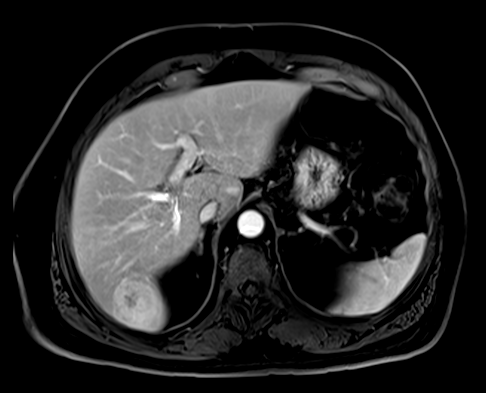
MRI abdomen, liver protocol, axial slice.
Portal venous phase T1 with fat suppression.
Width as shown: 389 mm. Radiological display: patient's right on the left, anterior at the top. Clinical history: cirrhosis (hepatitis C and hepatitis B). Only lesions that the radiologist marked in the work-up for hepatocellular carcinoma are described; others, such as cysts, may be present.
- Findings: There is an observation of 50 mm in segments 6 and 7. It remains hyperintense to the liver in the portal venous phase without washout. The radiologist also recorded an enhancing capsule in the portal venous phase. There is a 14 mm segment 1 observation. It stays brighter than the liver in the portal venous phase (no washout) and shows no capsule.
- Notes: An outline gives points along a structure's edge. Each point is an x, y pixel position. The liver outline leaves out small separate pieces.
- Position: Outline of the observation in segments 6 and 7: 124,282 139,283 151,289 159,307 159,322 151,327 135,327 122,321 117,316 114,306 114,295. The outline of the observation in segment 1 runs through 227,188 237,188 238,195 236,196 228,193.
Liver outline: 246,81 306,83 309,86 279,117 270,135 266,162 251,174 237,175 222,171 203,155 194,138 185,132 178,134 171,141 172,162 163,176 164,182 181,181 200,175 220,176 236,181 238,196 235,206 220,221 218,221 218,217 222,211 221,202 212,196 206,198 196,211 196,233 189,246 172,263 159,269 153,275 154,284 166,311 166,324 163,328 154,333 147,333 136,328 126,327 109,314 96,300 75,264 71,253 69,223 71,221 72,201 84,158 93,141 108,123 145,101 160,96 193,92.